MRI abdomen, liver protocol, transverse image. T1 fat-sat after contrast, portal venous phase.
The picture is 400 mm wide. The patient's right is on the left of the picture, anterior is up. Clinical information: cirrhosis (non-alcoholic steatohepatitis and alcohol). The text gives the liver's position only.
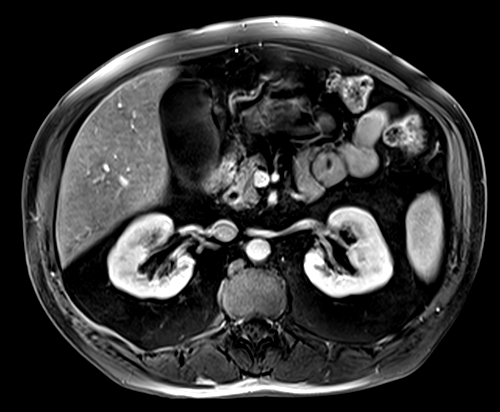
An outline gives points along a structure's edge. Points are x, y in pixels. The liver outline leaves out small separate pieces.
The outline of the liver runs through 170,66 174,70 162,85 161,93 159,95 159,123 161,125 162,161 169,179 170,196 153,207 122,221 103,237 88,245 77,259 71,262 66,260 59,253 59,248 57,246 57,229 59,227 60,184 62,182 63,168 66,162 68,146 73,133 93,109 96,101 107,91 131,80 134,77 146,74 156,69 168,68.